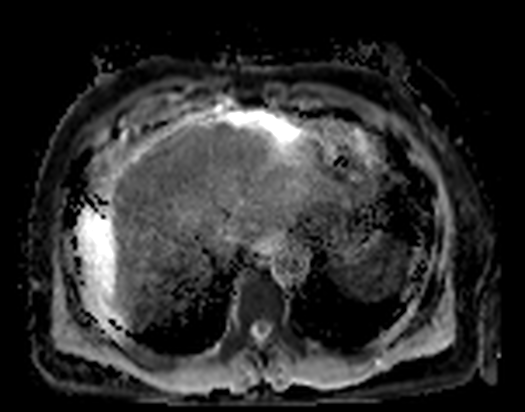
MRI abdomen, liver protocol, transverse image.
ADC map.
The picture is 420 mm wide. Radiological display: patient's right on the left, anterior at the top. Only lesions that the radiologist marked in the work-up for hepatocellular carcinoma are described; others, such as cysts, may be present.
IMPRESSION: No hepatocellular carcinoma was diagnosed in this patient. Background: cirrhosis.